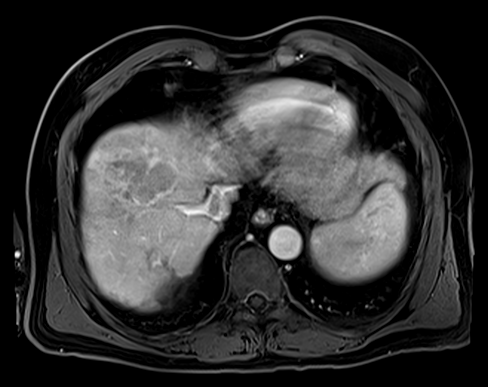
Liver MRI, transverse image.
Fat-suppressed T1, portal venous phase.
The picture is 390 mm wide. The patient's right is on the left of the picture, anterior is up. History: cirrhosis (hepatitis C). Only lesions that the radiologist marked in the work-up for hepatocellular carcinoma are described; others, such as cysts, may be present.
FINDINGS: There is a 70 mm observation in segment VIII. It is darker than the liver in the portal venous phase (washout) and is bordered by an enhancing capsule.
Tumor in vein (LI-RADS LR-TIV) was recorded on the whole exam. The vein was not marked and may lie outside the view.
Conclusion: Recorded as hepatocellular carcinoma.